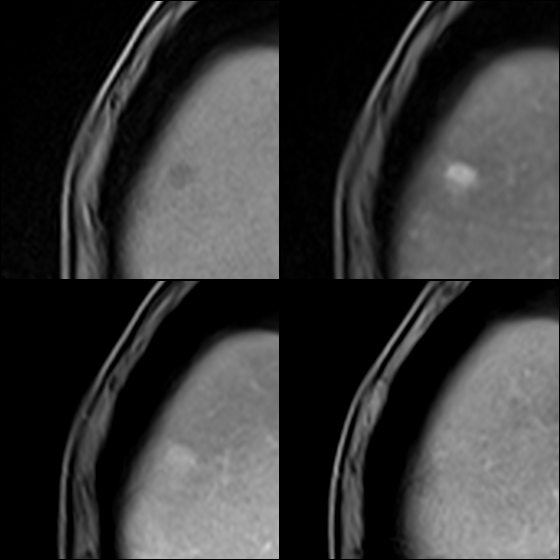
MRI abdomen, liver protocol with extracellular contrast, four enlarged views of one part of the liver in one picture.
Top row, left to right: pre-contrast T1; arterial phase. Bottom row: portal venous phase; delayed phase.
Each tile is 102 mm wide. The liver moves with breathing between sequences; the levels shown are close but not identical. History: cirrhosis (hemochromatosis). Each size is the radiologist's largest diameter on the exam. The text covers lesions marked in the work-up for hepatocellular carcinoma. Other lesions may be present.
Findings: A 1.2 cm lesion in segment 7 is seen. It is darker than the liver on pre-contrast T1. It shows arterial phase hyperenhancement. It remains hyperintense to the liver in the portal venous phase without washout and has no enhancing capsule. It cannot be told from the liver in the delayed phase.
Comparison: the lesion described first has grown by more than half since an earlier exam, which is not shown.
Impression: 1.2 cm segment 7 lesion. Major features: arterial phase hyperenhancement and threshold growth. LI-RADS LR-4. The major features alone would give LR-5; the radiologist chose one step lower. The radiologist's working diagnosis was a dysplastic nodule.